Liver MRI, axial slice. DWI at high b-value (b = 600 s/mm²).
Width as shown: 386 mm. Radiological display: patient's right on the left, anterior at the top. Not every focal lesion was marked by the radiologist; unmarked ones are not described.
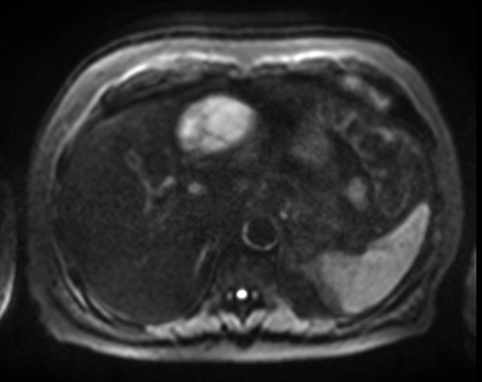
FINDINGS: There is a 6.2 cm observation in segments II and III. It is much brighter than the liver on high b-value diffusion.
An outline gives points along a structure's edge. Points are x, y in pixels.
The outline of the observation runs through (210, 95) (225, 95) (238, 99) (255, 110) (253, 129) (246, 140) (225, 152) (198, 154) (184, 150) (176, 136) (176, 123) (186, 108).